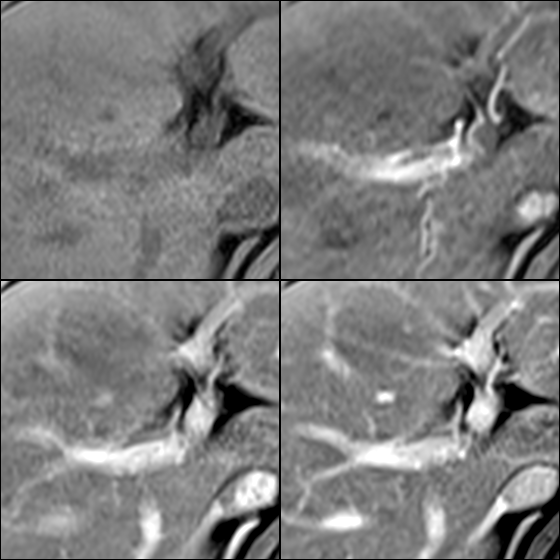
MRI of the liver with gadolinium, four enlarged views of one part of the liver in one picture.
Tiles from left to right. Upper row: pre-contrast T1; arterial phase. Lower row: portal venous phase; delayed phase.
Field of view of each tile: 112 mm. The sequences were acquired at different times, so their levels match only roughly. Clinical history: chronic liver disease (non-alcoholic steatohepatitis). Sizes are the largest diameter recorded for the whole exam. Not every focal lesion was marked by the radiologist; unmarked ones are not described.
IMPRESSION: This patient had no HCC.